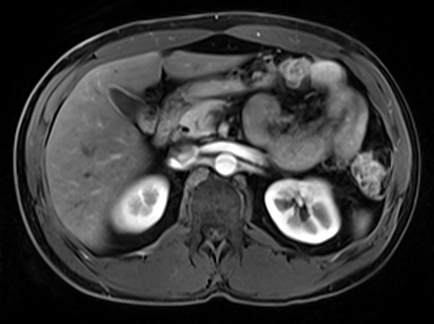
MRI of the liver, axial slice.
Arterial phase T1 with fat suppression.
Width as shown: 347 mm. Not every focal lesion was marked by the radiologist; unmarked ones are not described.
Conclusion: This patient had no HCC. Chronic liver disease without cirrhosis.
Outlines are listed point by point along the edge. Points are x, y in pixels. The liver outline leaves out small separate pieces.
The outline of the liver runs through 179,52 221,58 238,58 254,54 251,57 220,70 212,70 187,76 172,74 164,65 162,65 159,68 158,78 153,82 146,84 140,90 134,90 126,86 120,86 113,83 108,86 108,102 116,113 131,126 141,140 148,151 149,163 138,176 121,188 113,198 105,221 105,242 102,247 95,248 81,239 66,224 56,200 57,195 54,188 54,182 48,166 48,151 54,138 61,113 66,103 83,80 94,70 120,61 143,58 154,53 157,53 160,58 168,58.